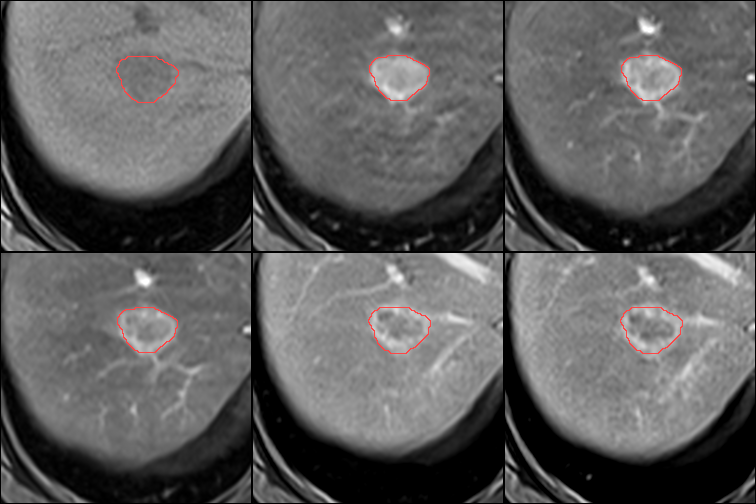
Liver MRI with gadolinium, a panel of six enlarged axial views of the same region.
Top row, left to right: pre-contrast T1; first of three arterial acquisitions; second of three arterial acquisitions. Bottom row: arterial phase, third of three in one breath-hold; portal venous phase; delayed phase.
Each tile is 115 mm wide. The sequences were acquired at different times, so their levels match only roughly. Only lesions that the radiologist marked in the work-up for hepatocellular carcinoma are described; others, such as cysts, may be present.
This image shows a 30 mm mass in segment 7. It is hypointense on pre-contrast T1. It enhances more than the liver in the arterial phase. It is hyperenhancing in the arterial phase. It shows arterial phase hyperenhancement. It shows subtle washout in the portal venous phase and is bordered by an enhancing capsule. It is darker than the liver in the delayed phase (washout).
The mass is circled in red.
LR-5 (definitely HCC). Biopsy: poorly differentiated hepatocellular carcinoma.